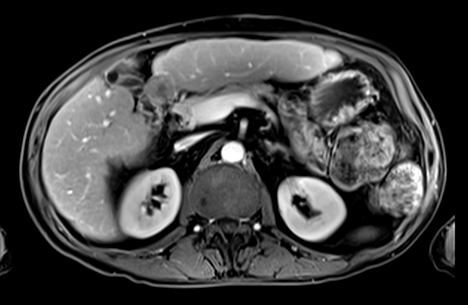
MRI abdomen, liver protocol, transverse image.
Delayed phase T1 with fat suppression.
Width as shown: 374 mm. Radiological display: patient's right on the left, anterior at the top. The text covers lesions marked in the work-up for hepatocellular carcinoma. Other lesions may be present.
{"findings": "There is a 26 mm observation in segment 3. It shows washout in the delayed phase. The radiologist also recorded an enhancing capsule in the delayed phase.",
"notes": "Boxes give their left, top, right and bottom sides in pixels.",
"position": "The observation lies within left=145, top=72, right=178, bottom=104.", "impression": "With all sequences, the radiologist's category is LI-RADS LR-5. Tissue diagnosis: poorly differentiated HCC."}